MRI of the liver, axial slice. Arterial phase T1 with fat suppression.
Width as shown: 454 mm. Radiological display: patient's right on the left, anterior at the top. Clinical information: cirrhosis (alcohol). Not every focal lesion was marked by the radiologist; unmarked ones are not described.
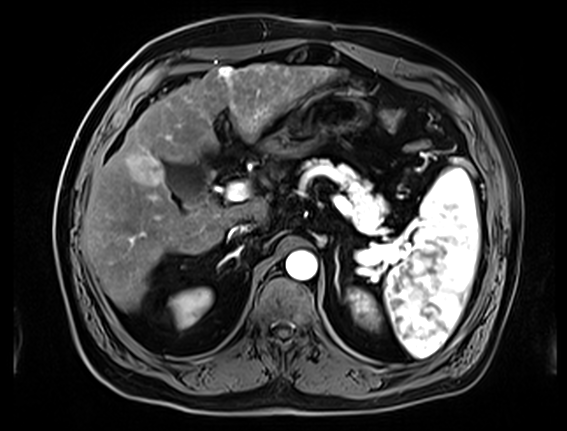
Reading: This image shows a 4.8 cm segment 5 lesion. It shows arterial phase hyperenhancement. It is cut away from its widest part here.
IMPRESSION: With all sequences, the radiologist's category is LR-5 (definitely HCC). Biopsy showed well differentiated hepatocellular carcinoma.